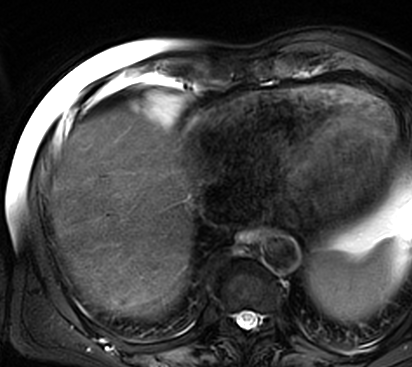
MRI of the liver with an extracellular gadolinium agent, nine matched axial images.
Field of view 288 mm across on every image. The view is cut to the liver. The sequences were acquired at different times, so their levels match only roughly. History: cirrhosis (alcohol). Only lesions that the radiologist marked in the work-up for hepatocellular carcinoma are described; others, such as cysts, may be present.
1. T2 with fat suppression.
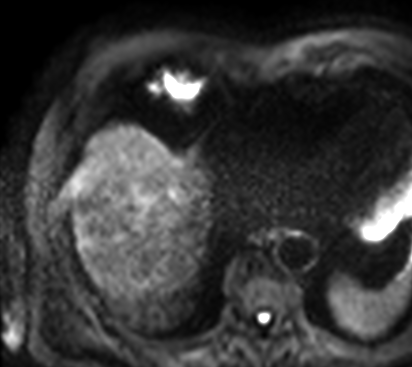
2. Diffusion-weighted, high b-value, b800.
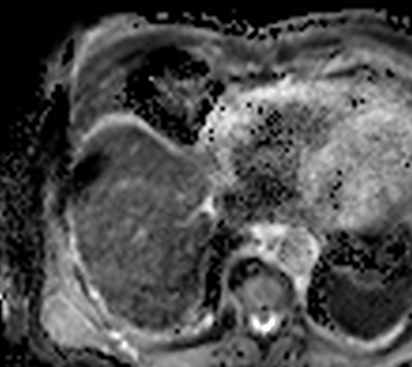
3. ADC map.
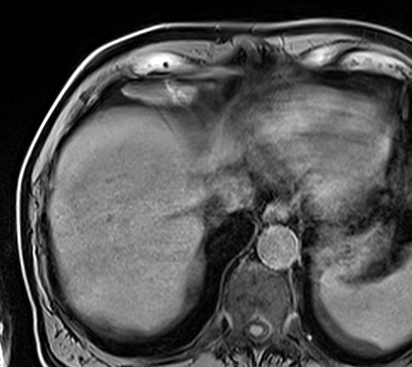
4. Unenhanced T1 fat-sat.
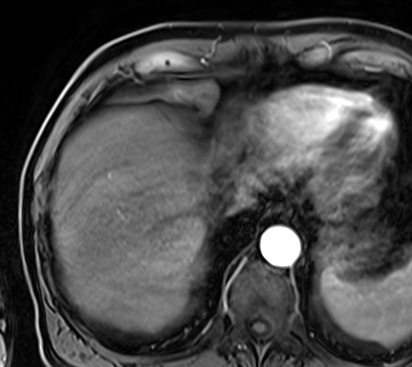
5. First of three arterial acquisitions.
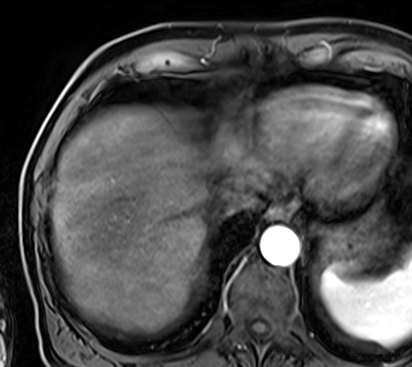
6. Arterial phase, second of three in one breath-hold.
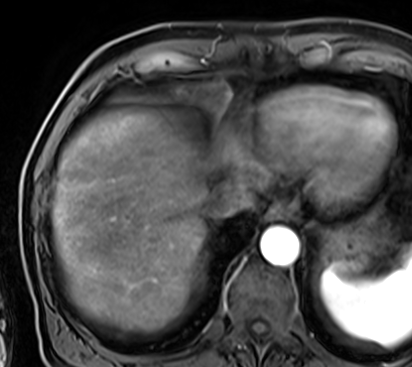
7. Arterial phase, third of three in one breath-hold.
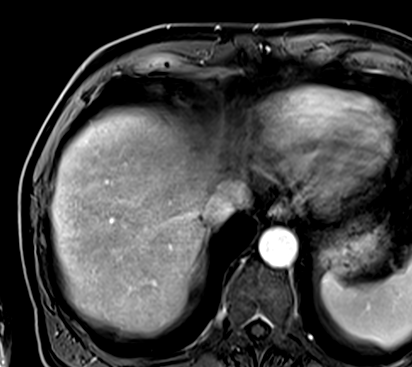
8. Portal venous phase T1 with fat suppression.
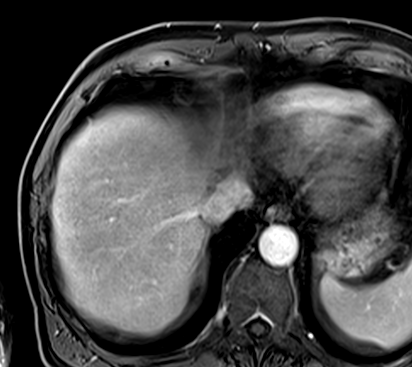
9. Delayed phase T1 with fat suppression.
Summary: This patient had no HCC.